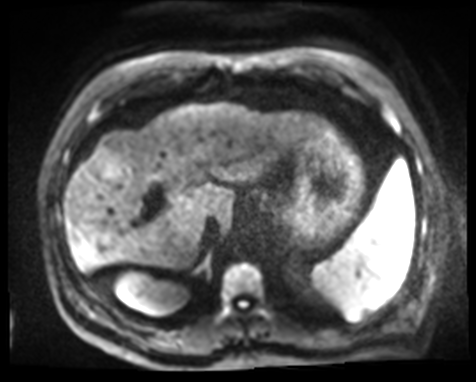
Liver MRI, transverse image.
DWI at high b-value (b = 800).
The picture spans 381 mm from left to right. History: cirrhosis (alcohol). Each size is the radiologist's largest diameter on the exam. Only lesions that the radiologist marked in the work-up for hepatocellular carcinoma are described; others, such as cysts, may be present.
Nodule of 28 mm in segment VIII. It is brighter than the liver on high b-value diffusion.
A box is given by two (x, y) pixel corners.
The nodule lies within (102, 156)-(131, 184). On the whole exam it was read as LI-RADS category LR-5 (definitely HCC). Diagnosed as hepatocellular carcinoma on imaging.